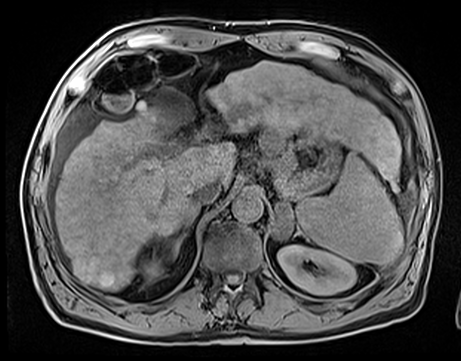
MRI abdomen, liver protocol, transverse image.
Unenhanced T1 fat-sat.
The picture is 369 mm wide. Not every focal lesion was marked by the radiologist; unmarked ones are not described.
Description: A 16 mm lesion in segment 7 is seen. It is brighter than the liver on pre-contrast T1.
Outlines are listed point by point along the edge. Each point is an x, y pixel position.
The outline of the lesion runs through (104, 273) (113, 274) (113, 282) (109, 286) (105, 286) (101, 280).